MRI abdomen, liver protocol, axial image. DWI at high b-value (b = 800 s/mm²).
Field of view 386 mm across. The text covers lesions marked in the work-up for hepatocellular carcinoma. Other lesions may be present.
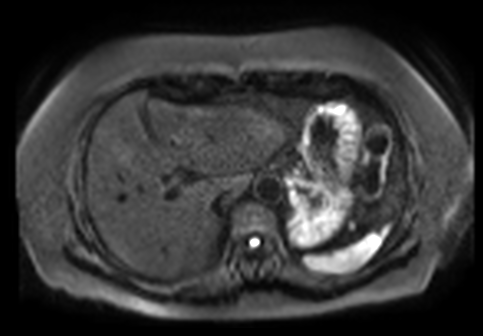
No HCC was found on this exam. Chronic liver disease without cirrhosis.